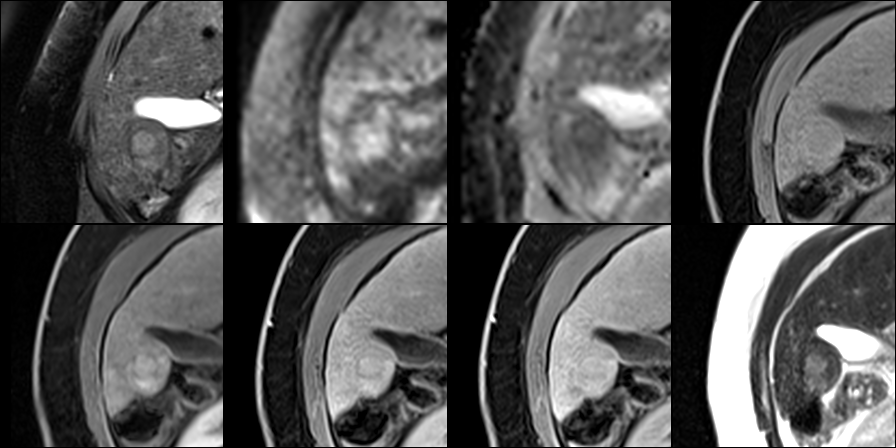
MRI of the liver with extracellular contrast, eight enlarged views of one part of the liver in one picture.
Top row, left to right: fat-suppressed T2; high-b DWI; ADC map; pre-contrast T1. Bottom row: arterial phase; portal venous phase; delayed phase; T2 HASTE.
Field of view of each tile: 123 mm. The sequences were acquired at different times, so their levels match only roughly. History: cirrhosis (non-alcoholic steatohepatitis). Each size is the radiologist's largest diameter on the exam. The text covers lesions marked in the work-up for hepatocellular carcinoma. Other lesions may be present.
There is a 30 mm lesion in segment V. It is slightly brighter than the liver on T2. It has high signal on high b-value diffusion. It is visible on the ADC map. It is about isointense to the liver on pre-contrast T1. It is hyperenhancing in the arterial phase. It does not wash out in the portal venous phase.
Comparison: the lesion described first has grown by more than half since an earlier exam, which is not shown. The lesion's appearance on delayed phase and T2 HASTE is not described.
Major features: arterial phase hyperenhancement, an enhancing capsule and threshold growth. LR-5, definitely HCC. Biopsy: well differentiated hepatocellular carcinoma.